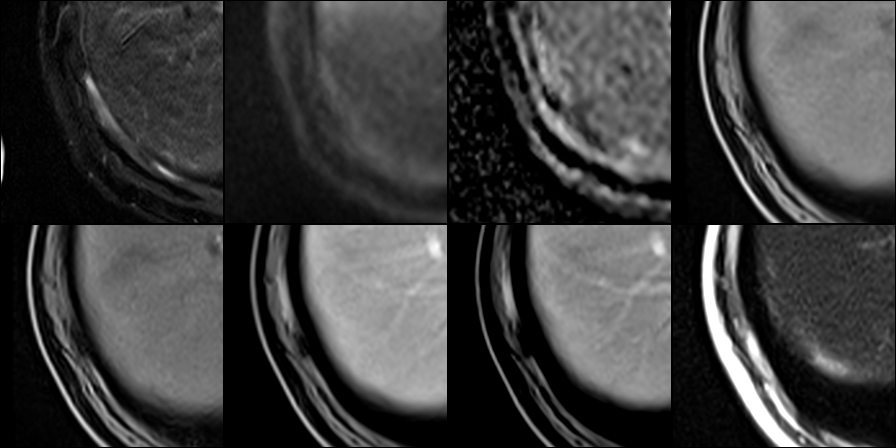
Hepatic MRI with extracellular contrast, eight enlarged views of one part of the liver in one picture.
Top row, left to right: fat-suppressed T2; high-b DWI; ADC map; pre-contrast T1. Bottom row: arterial phase; portal venous phase; delayed phase; T2 HASTE.
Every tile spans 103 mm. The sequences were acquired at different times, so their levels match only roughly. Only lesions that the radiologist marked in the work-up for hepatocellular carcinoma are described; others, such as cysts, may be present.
No hepatocellular carcinoma was diagnosed in this patient. Known cirrhosis.